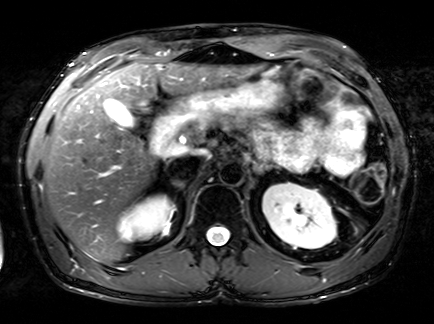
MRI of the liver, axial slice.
T2 with fat suppression.
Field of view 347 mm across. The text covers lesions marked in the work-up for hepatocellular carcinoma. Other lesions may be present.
- Impression: No HCC was found on this exam. Chronic liver disease without cirrhosis.
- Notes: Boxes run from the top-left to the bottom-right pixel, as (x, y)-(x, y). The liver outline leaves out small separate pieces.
The liver lies within (46, 64)-(266, 261).